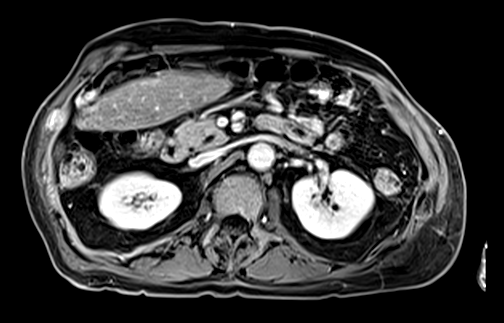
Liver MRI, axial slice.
Fat-suppressed T1, delayed phase.
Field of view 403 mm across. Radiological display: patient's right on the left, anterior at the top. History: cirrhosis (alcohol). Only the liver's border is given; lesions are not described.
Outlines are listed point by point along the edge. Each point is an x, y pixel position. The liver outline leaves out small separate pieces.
The liver's border passes through 153,73 228,76 232,78 232,84 221,97 208,105 181,117 174,123 145,129 84,129 79,123 79,116 82,112 82,108 92,97 106,92 130,76.